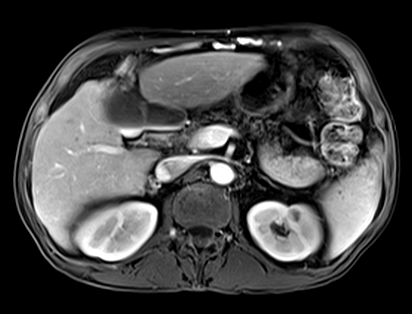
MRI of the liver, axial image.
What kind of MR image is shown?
Portal venous phase T1 with fat suppression.
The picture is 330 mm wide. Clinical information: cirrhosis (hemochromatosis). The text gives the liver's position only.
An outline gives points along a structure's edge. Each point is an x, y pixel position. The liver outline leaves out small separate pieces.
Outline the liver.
The liver's border passes through 91,75 102,77 107,84 107,91 104,93 101,101 103,103 103,115 106,121 116,130 119,135 120,142 123,145 129,145 131,147 158,147 160,149 160,156 153,178 153,183 137,201 129,204 86,205 82,208 76,216 73,230 71,232 71,243 78,254 71,257 58,244 31,205 28,197 28,169 35,141 46,121 46,118 66,95 71,93 85,78. Another part of it: 231,52 253,52 261,56 261,63 230,98 220,103 209,104 206,106 163,106 155,103 147,97 138,79 140,70 167,58 178,55 192,55 194,53.